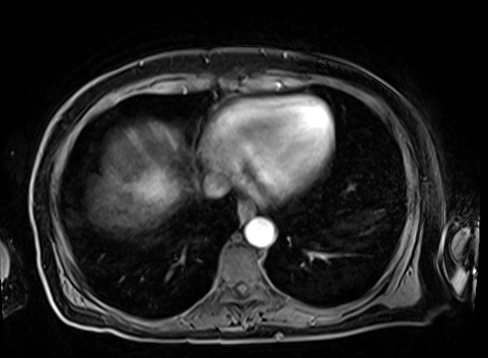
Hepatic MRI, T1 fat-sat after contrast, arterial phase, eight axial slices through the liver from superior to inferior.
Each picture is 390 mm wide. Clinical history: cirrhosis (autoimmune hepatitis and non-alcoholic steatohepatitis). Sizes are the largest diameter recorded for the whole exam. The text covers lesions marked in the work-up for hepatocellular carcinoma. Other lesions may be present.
Image 1 of 8
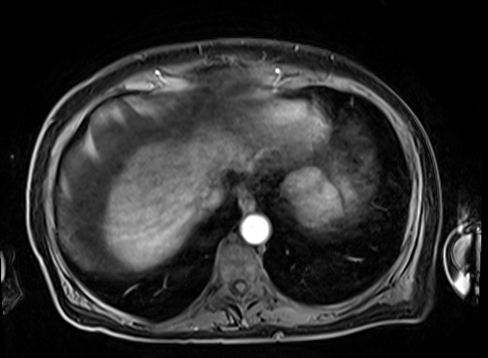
Image 2 of 8
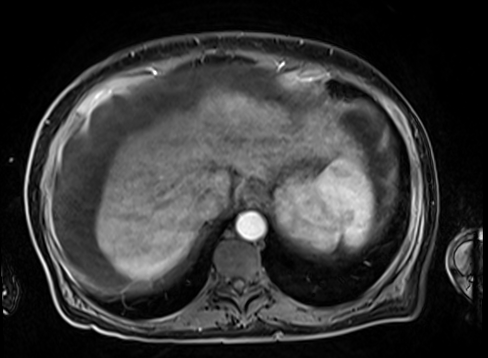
Image 3 of 8
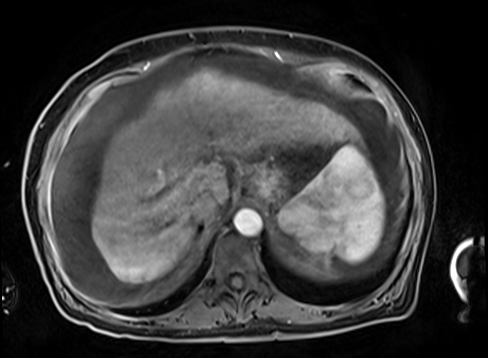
Image 4 of 8
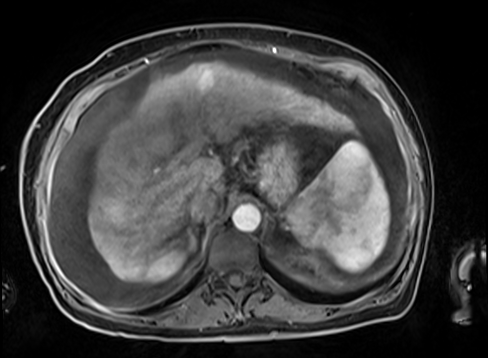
Image 5 of 8: A nodule of 15 mm in segment VI shows arterial phase hyperenhancement. An 18 mm nodule in segment III enhances more than the liver in the arterial phase.
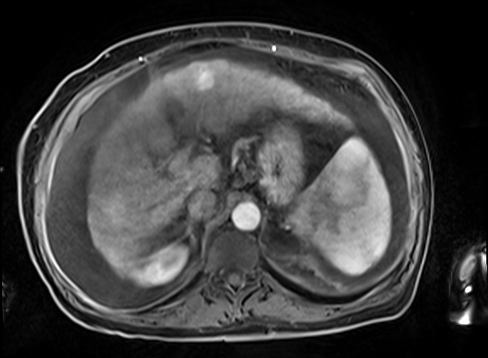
Image 6 of 8: The nodule in segment III is seen again.
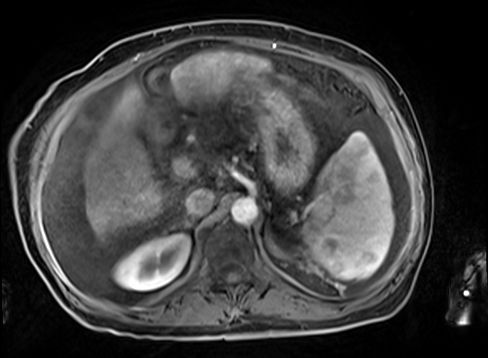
Image 7 of 8
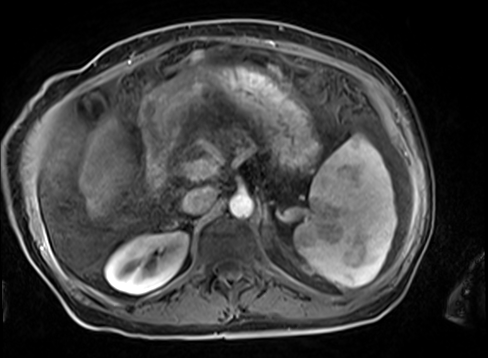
Image 8 of 8
Two lesions marked on this exam: nodule of 18 mm in segment III, LR-5, HCC by imaging; 15 mm nodule in segment VI, LR-5, HCC by imaging. Recorded pattern: multiple tumors; Barcelona criteria: early stage. Background liver as recorded for the exam: moderate cirrhotic distortion, a nodular contour and varices as a sign of portal hypertension.